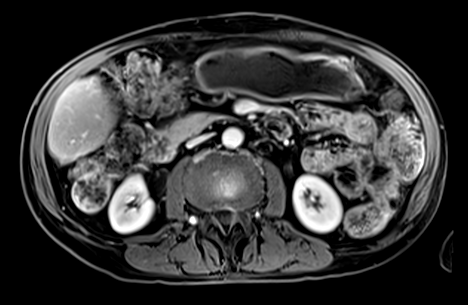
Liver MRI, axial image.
T1 fat-sat after contrast, delayed phase.
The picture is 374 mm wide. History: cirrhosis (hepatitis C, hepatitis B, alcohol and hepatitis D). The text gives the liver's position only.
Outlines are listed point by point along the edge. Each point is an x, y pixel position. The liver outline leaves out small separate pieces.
The liver's border passes through 87,77 95,77 105,86 113,101 113,115 102,132 101,138 96,143 72,159 57,160 51,150 48,138 50,123 53,119 60,98 75,83 78,83 80,80.